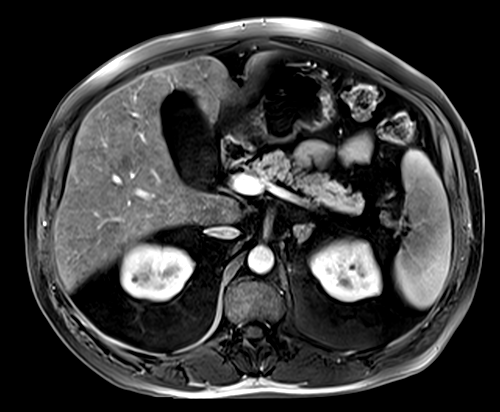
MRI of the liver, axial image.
Portal venous phase T1 with fat suppression.
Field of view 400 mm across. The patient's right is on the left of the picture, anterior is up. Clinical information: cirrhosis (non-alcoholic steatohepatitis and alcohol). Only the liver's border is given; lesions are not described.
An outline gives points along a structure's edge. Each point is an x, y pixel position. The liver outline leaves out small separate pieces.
The liver's border passes through 197,55 215,55 222,64 229,99 225,112 217,123 212,124 198,101 186,89 178,85 171,87 167,91 161,113 161,132 176,171 187,183 198,191 213,191 234,196 245,207 247,214 244,222 240,226 190,226 188,228 154,229 137,237 92,281 80,289 74,290 63,277 62,267 57,257 57,226 63,196 63,156 74,131 87,112 96,106 99,99 120,83 125,83 147,69 171,65 178,60. A separate part of the liver in this plane: 264,52 268,52 269,60 267,63 267,70 262,78 254,84 252,82 245,81 243,79 243,74 246,70 246,60 249,57 262,54.